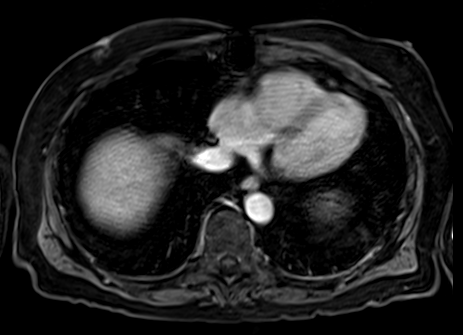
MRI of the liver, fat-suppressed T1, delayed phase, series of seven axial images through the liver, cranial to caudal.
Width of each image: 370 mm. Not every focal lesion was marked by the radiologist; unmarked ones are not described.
Image 1 of 7
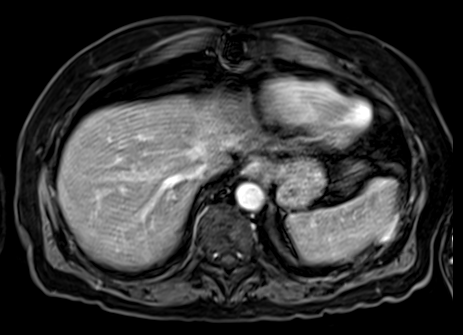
Image 2 of 7: An observation in segments 2 and 4 is brighter than the liver in the delayed phase.
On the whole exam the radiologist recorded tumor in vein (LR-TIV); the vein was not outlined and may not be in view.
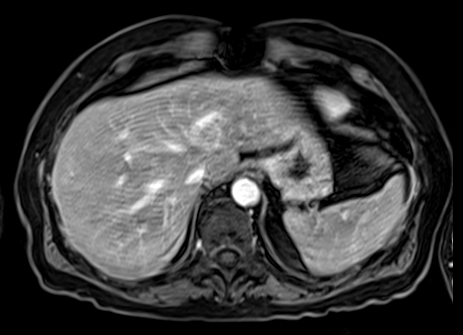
Image 3 of 7: The observation is seen again.
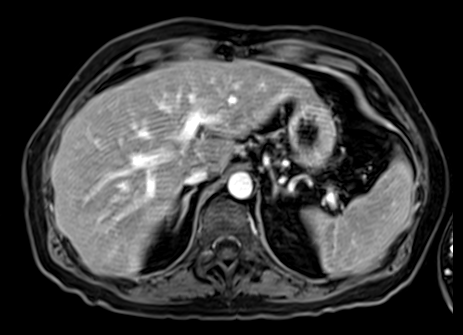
Image 4 of 7
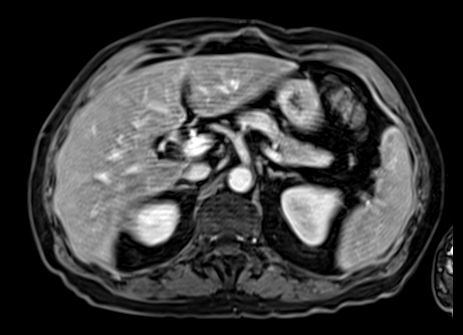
Image 5 of 7
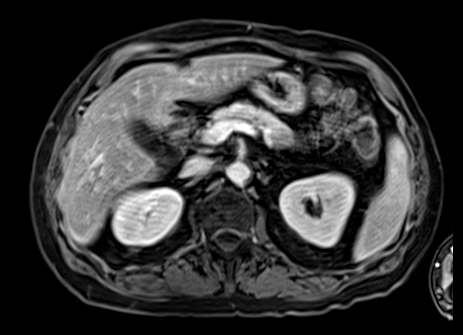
Image 6 of 7
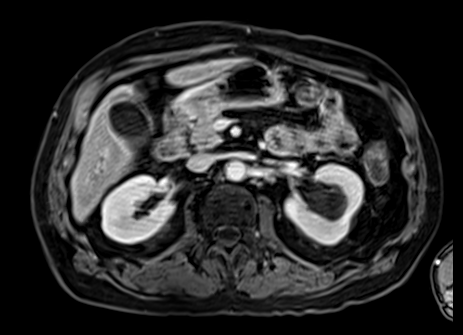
Image 7 of 7
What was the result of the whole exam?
One lesion marked on this exam: observation in segments 2 and 4, biopsy-proven HCC. Recorded pattern: single tumor; Barcelona criteria: early stage. Background: cirrhosis. The radiologist recorded mild cirrhotic distortion.